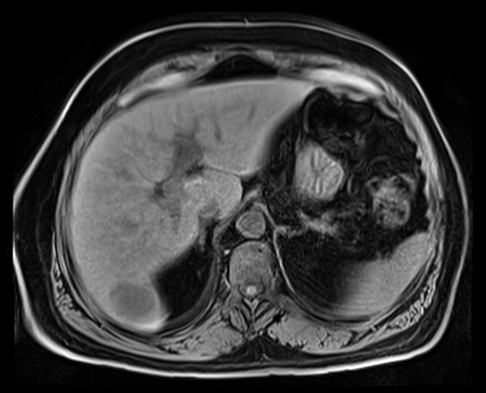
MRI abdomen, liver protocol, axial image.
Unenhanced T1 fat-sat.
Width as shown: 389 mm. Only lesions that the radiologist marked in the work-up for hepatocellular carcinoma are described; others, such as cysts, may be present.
Description: This image shows a mass of 50 mm in segments 6 and 7. It has low signal on pre-contrast T1.
Summary: Reading of the full exam: LR-5, definitely HCC. Diagnosed as hepatocellular carcinoma on imaging.